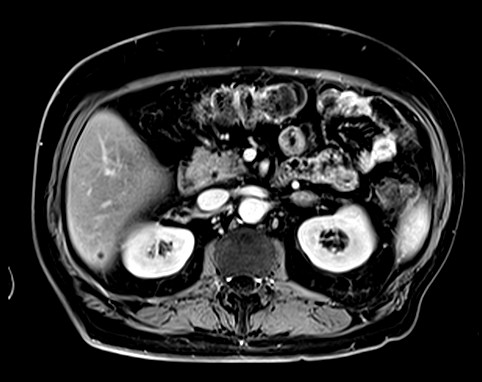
Hepatic MRI, axial image.
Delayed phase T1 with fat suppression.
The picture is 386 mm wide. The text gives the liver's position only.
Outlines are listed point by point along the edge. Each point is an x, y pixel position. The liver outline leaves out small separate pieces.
Liver outline: (102, 110) (109, 110) (121, 119) (131, 135) (135, 147) (152, 167) (160, 183) (161, 189) (160, 192) (126, 227) (118, 241) (115, 265) (111, 267) (102, 267) (87, 259) (80, 251) (68, 226) (69, 157) (77, 138) (94, 115).